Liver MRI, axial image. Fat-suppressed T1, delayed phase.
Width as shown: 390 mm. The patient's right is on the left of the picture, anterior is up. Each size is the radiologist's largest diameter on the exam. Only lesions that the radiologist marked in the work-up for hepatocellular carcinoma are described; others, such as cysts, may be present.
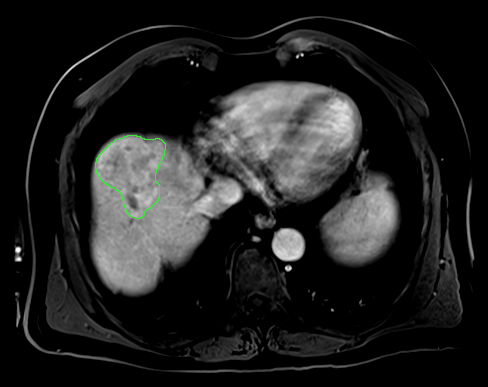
- Findings: A 7.0 cm lesion in segment 8 is seen. It shows subtle washout in the delayed phase and is bordered by an enhancing capsule.
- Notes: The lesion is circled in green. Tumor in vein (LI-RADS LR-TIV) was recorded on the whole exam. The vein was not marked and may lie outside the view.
- Impression: Recorded diagnosis: HCC.